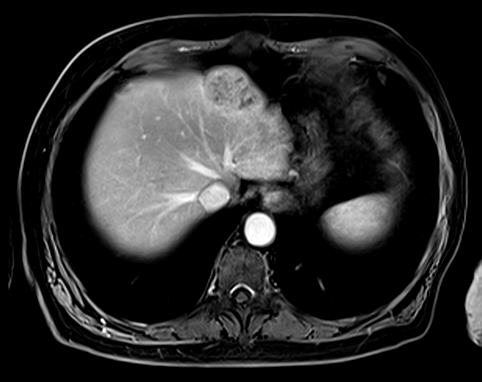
MRI of the liver, transverse image.
Fat-suppressed T1, portal venous phase.
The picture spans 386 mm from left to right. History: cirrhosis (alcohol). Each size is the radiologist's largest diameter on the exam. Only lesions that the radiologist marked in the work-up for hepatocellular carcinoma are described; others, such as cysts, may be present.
A 62 mm lesion in segments 2 and 3 is seen. It shows washout in the portal venous phase. This slice passes off its center. The radiologist also recorded an enhancing capsule in the portal venous phase.
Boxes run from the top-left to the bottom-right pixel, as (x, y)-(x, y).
The lesion lies within (204, 68)-(260, 106). Reading of the full exam: LI-RADS LR-5. HCC by imaging criteria.